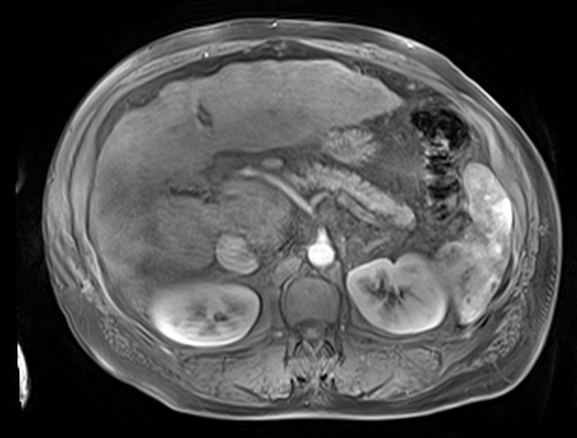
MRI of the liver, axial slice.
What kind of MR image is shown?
T1 fat-sat after contrast, arterial phase.
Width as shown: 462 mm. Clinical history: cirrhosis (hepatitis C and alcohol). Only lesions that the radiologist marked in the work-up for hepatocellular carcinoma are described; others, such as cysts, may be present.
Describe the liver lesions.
This patient had no HCC.